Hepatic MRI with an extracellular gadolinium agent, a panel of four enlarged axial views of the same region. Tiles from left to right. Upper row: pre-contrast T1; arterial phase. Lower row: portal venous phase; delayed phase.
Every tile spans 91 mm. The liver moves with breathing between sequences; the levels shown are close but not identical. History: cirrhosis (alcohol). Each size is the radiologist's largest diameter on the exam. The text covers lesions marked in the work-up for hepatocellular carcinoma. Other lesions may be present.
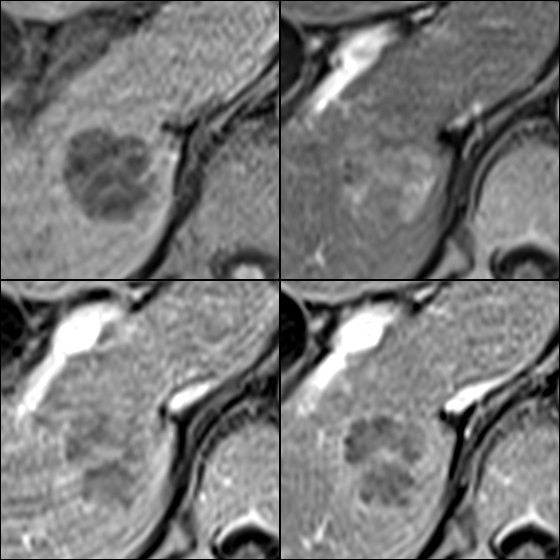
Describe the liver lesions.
There is a 35 mm lesion in segment 7. It is hypointense on pre-contrast T1. It is hyperenhancing in the arterial phase. It is darker than the liver in the portal venous phase (washout) and has an enhancing capsule. It washes out in the delayed phase.
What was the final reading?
Lesion of 35 mm in segment 7. Major LI-RADS features recorded: arterial phase hyperenhancement, washout and an enhancing capsule. Further features on the exam: fat in the lesion. LR-5 (definitely HCC). Biopsy showed well differentiated hepatocellular carcinoma.